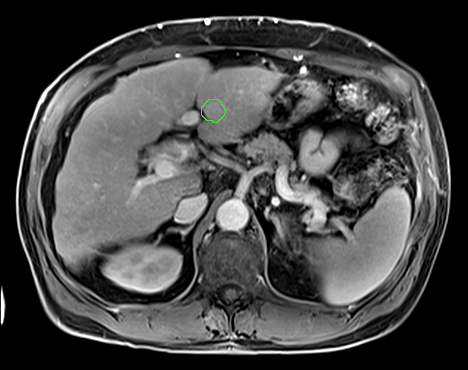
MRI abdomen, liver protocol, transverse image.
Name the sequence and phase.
T1 fat-sat after contrast, portal venous phase.
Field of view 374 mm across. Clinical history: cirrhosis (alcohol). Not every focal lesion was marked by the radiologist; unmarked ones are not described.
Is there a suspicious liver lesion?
A 1.6 cm segment III observation is seen. It shows no washout in the portal venous phase and has no enhancing capsule.
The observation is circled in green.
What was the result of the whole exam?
With all sequences, the radiologist's category is LI-RADS category LR-4 (probably HCC). Tissue diagnosis: moderately differentiated HCC.